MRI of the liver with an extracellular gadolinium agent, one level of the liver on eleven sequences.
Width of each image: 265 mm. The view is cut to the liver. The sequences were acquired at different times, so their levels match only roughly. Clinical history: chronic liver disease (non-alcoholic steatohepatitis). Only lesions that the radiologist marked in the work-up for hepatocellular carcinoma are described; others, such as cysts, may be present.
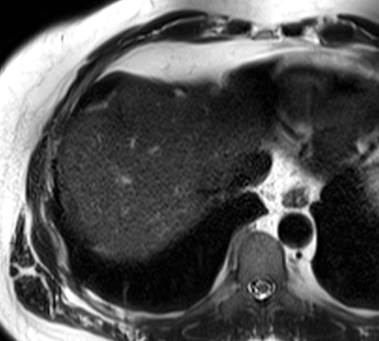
Image 1: Single-shot T2 without fat suppression.
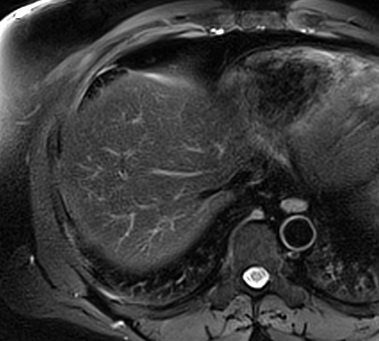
Image 2: T2 with fat suppression.
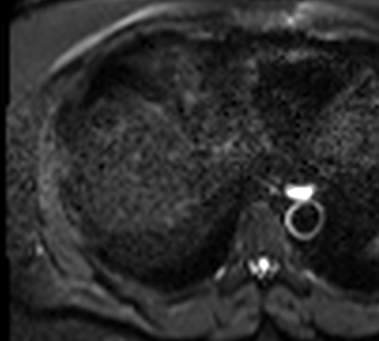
Image 3: DWI at low b-value, b40.
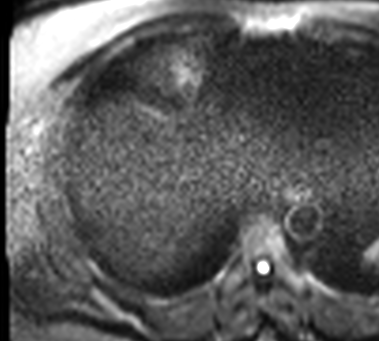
Image 4: Diffusion-weighted, high b-value (b = 800 s/mm²).
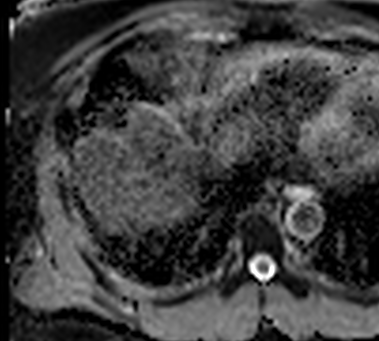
Image 5: ADC map.
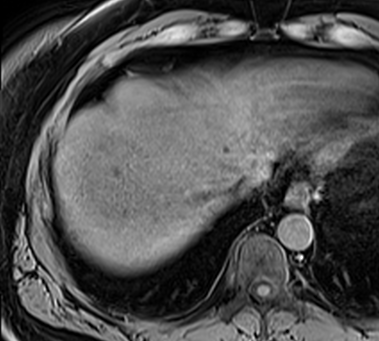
Image 6: Pre-contrast T1 with fat suppression.
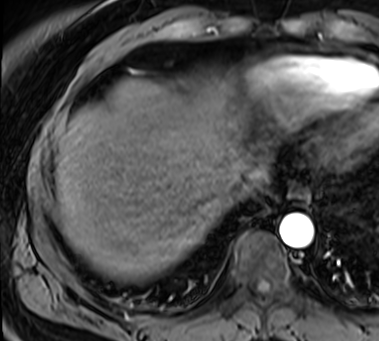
Image 7: Arterial phase, first of three in one breath-hold.
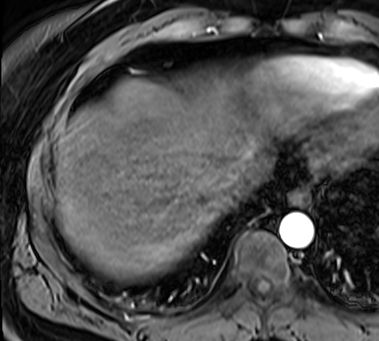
Image 8: Arterial phase, second of three in one breath-hold.
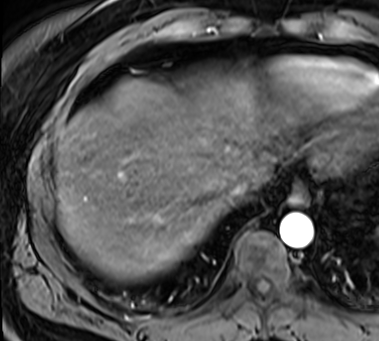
Image 9: Third of three arterial acquisitions.
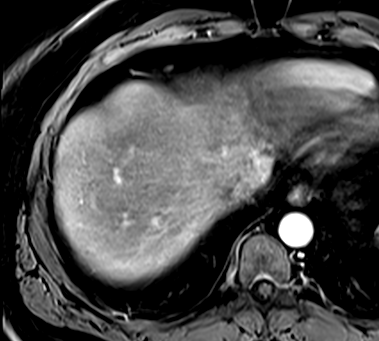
Image 10: Portal venous phase T1 with fat suppression.
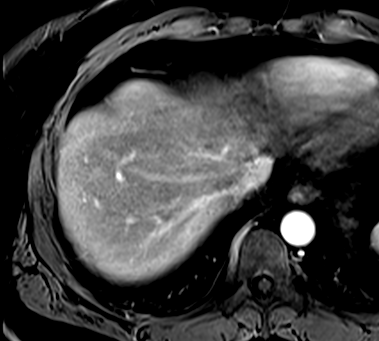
Image 11: T1 fat-sat after contrast, delayed phase.
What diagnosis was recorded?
This patient had no HCC.